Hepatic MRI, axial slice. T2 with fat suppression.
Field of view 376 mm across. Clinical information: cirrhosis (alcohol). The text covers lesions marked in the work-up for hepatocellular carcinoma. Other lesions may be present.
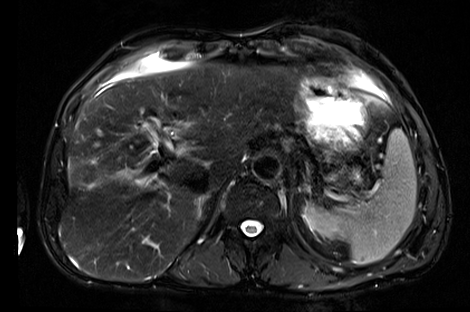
No hepatocellular carcinoma was diagnosed in this patient.